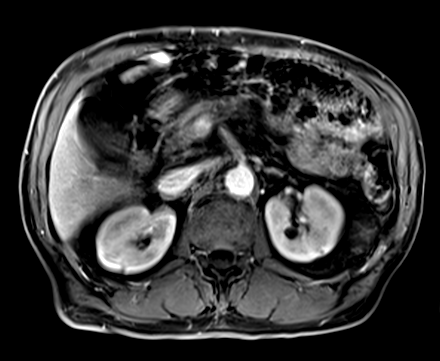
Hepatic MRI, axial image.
Portal venous phase T1 with fat suppression.
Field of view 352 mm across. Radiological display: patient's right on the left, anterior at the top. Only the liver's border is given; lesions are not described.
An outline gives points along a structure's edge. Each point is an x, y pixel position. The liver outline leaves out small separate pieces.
Liver outline: 99,71 101,72 102,82 83,101 82,113 92,129 92,133 101,142 101,144 114,154 121,155 123,157 132,157 138,163 140,169 148,180 148,184 147,190 140,197 117,208 111,209 94,220 92,227 85,235 86,261 84,261 69,249 62,233 59,219 54,212 54,204 50,194 50,187 52,184 52,152 60,125 74,100 74,97 80,88 90,80 96,72. Another part of it: 169,51 179,51 182,55 178,61 151,77 146,79 129,80 124,75 124,71 132,60 145,56 166,54.